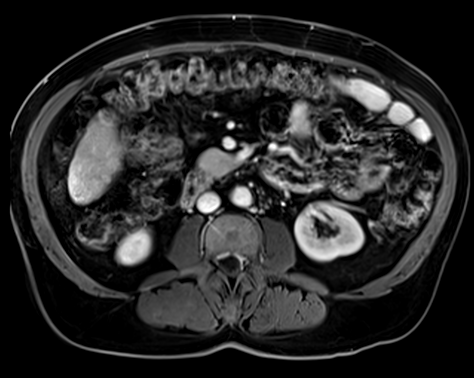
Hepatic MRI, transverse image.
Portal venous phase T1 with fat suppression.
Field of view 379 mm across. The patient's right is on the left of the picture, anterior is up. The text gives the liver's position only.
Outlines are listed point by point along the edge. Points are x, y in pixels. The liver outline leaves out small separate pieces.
Liver outline: (104, 117) (108, 118) (111, 133) (113, 135) (113, 144) (116, 150) (116, 160) (114, 162) (115, 167) (101, 189) (89, 199) (84, 199) (82, 201) (80, 199) (75, 199) (75, 196) (72, 193) (71, 176) (74, 164) (78, 159) (78, 152) (90, 129) (97, 121).